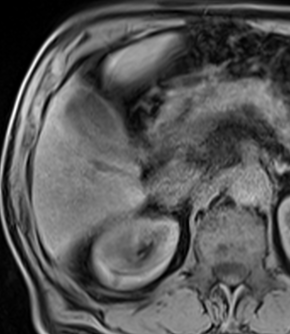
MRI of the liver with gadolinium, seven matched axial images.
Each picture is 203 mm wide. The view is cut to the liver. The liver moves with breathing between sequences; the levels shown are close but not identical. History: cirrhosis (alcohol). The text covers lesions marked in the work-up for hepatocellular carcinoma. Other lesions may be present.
1. Pre-contrast T1 with fat suppression. A 30 mm lesion in segment 5 has nearly the same signal as the liver on pre-contrast T1.
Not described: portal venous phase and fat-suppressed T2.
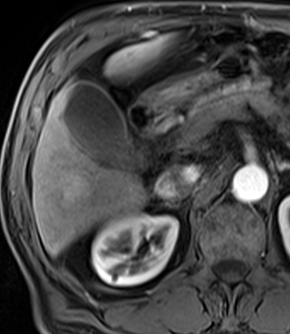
2. Fat-suppressed T1, arterial phase. The lesion is hyperenhancing in the arterial phase.
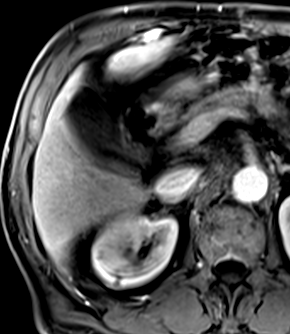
3. Fat-suppressed T1, portal venous phase.
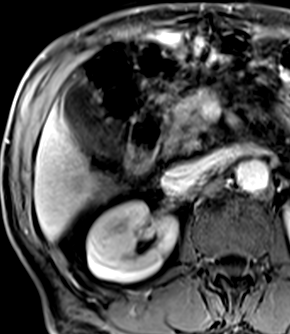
4. Fat-suppressed T1, delayed phase. The lesion shows washout in the delayed phase.
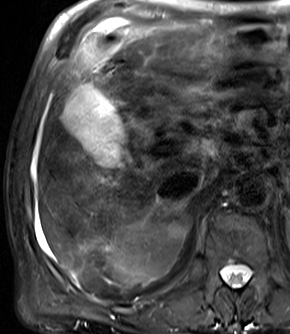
5. Fat-suppressed T2.
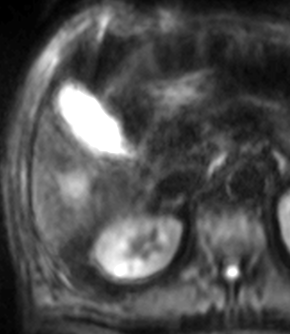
6. Diffusion-weighted, high b-value (b = 600). The lesion has high signal on high b-value diffusion.
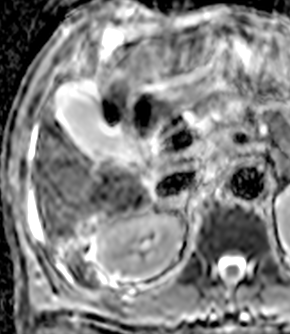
7. Apparent diffusion coefficient map. The lesion can be seen on the ADC map.
These views pass off its widest part. LR-5, definitely HCC. Diagnosed as hepatocellular carcinoma on imaging.